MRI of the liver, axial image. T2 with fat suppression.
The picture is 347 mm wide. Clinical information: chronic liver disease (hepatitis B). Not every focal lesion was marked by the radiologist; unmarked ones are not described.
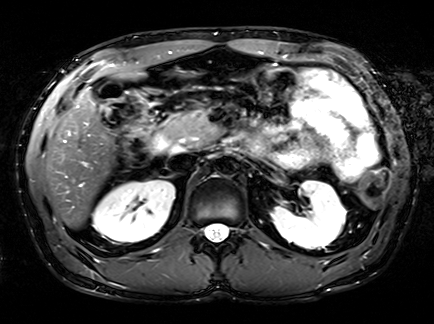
Conclusion: No hepatocellular carcinoma was diagnosed in this patient.
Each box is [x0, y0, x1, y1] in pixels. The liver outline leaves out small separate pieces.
The liver lies within [47, 90, 111, 225]. Another part of it: [110, 72, 146, 80].